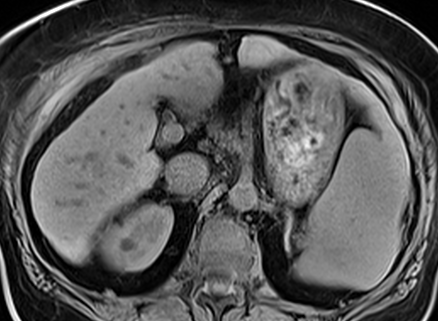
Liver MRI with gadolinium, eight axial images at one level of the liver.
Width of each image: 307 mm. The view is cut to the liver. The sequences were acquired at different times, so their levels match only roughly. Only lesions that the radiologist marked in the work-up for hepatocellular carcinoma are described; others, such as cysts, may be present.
(1/8) Unenhanced T1 fat-sat. An observation of 44 mm in segment IV is hypointense on pre-contrast T1.
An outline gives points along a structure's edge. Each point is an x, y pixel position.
The outline of the observation runs through (198, 76) (214, 76) (217, 81) (217, 88) (214, 98) (210, 102) (195, 107) (181, 100) (181, 89) (190, 79).
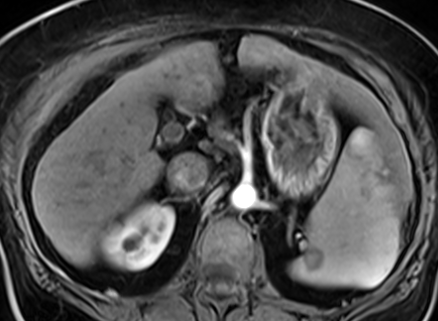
(2/8) Arterial phase, first of three in one breath-hold.
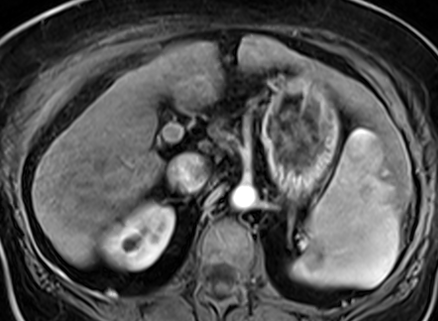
(3/8) Arterial phase, second of three in one breath-hold.
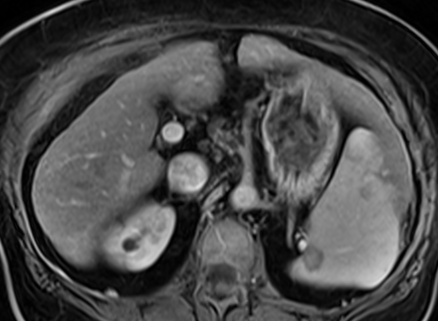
(4/8) Arterial phase, third of three in one breath-hold. The observation has nearly the same signal as the liver in the arterial phase. The outline of the observation runs through (199, 73) (206, 73) (213, 76) (217, 83) (217, 93) (212, 103) (200, 110) (192, 110) (181, 105) (173, 97) (172, 90) (180, 79).
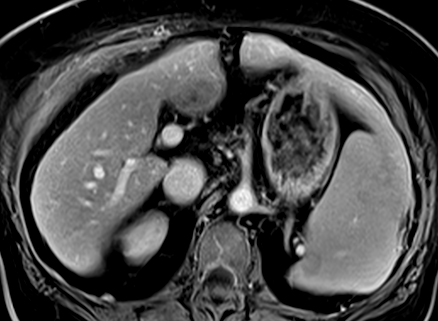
(5/8) Fat-suppressed T1, portal venous phase. The observation washes out in the portal venous phase. Outline of the observation: (190, 75) (210, 75) (219, 82) (219, 94) (217, 97) (208, 108) (203, 108) (196, 113) (186, 113) (171, 101) (172, 94) (177, 89) (178, 83) (186, 80).
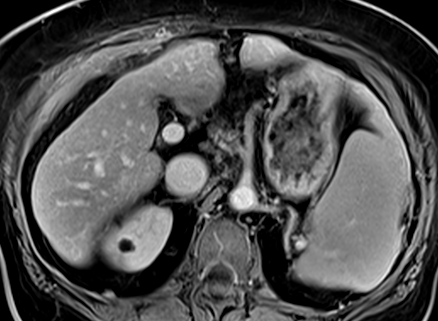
(6/8) Delayed phase T1 with fat suppression. The observation shows washout in the delayed phase. Outline of the observation: (200, 80) (209, 81) (214, 86) (214, 98) (202, 110) (195, 113) (188, 113) (177, 104) (177, 94) (192, 82).
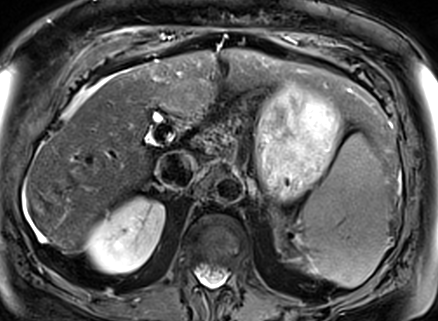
(7/8) Fat-suppressed T2. The observation has nearly the same signal as the liver on T2. The outline of the observation runs through (186, 78) (205, 80) (211, 91) (209, 101) (196, 109) (193, 114) (178, 114) (164, 109) (161, 102) (165, 94).
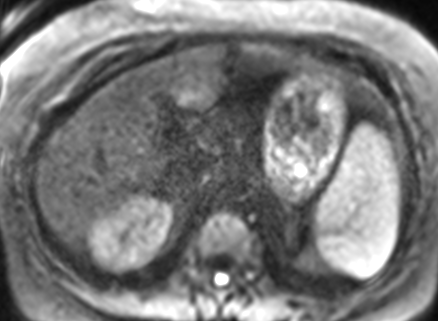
(8/8) DWI at high b-value, b800. The observation is mildly hyperintense on high b-value diffusion. The outline of the observation runs through (199, 72) (215, 72) (224, 79) (224, 82) (217, 90) (217, 98) (208, 107) (195, 111) (177, 103) (171, 88) (183, 78).
- Findings: The radiologist also recorded an enhancing capsule. Arterial phase hyperenhancement was recorded for this lesion but is not obvious on these images.
- Impression: Observation of 44 mm in segment IV. Also recorded: fat in the lesion. LR-5 (definitely HCC). Diagnosed as hepatocellular carcinoma on imaging.